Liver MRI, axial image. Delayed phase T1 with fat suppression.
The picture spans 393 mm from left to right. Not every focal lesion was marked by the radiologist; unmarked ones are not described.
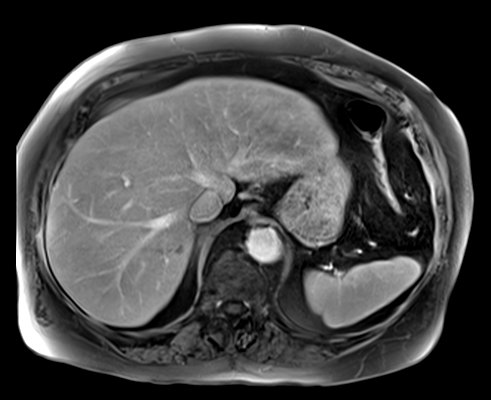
- Findings: This image shows a 12 mm segment VI observation. It is darker than the liver in the delayed phase (washout). An enhancing capsule in the delayed phase was recorded for this lesion.
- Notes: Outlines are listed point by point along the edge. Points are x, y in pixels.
- Position: The outline of the observation runs through 179,245 183,246 183,252 181,254 177,254 175,251.
- Impression: On the whole exam it was read as LI-RADS LR-5. Diagnosed as hepatocellular carcinoma on imaging.